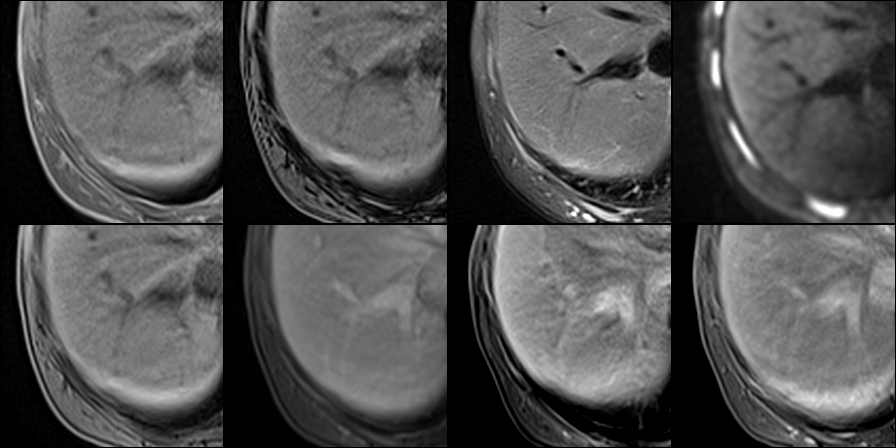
Hepatic MRI with gadolinium, a panel of eight enlarged axial views of the same region.
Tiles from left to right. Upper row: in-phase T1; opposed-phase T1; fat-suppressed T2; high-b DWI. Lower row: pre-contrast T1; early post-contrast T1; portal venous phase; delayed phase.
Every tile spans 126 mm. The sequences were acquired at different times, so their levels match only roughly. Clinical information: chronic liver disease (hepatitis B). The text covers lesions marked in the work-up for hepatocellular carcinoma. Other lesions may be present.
No hepatocellular carcinoma was diagnosed in this patient.